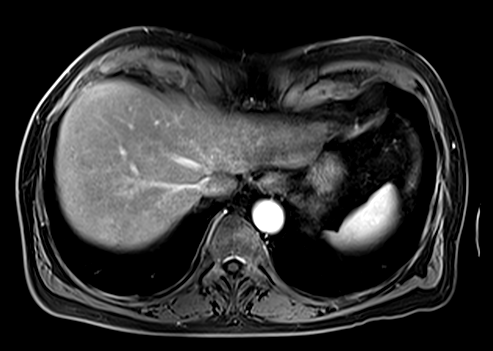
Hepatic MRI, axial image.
Delayed phase T1 with fat suppression.
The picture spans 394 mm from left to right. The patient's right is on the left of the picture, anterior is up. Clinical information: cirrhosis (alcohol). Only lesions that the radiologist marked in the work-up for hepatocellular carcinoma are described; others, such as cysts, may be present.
Description: There is a 3.0 cm mass in segment VII. It has nearly the same signal as the liver in the delayed phase. The radiologist also recorded an enhancing capsule in the delayed phase. Washout in the delayed phase was recorded for this lesion and is subtle at most on this image.
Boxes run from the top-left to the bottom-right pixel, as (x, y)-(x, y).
Position of the mass: (116, 180)-(148, 204).